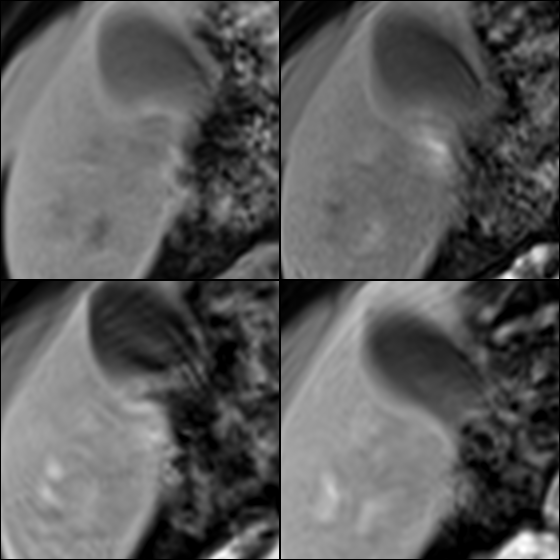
MRI abdomen, liver protocol with an extracellular gadolinium agent, four enlarged views of one part of the liver in one picture.
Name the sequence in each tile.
Tiles from left to right. Upper row: pre-contrast T1; arterial phase. Lower row: portal venous phase; delayed phase.
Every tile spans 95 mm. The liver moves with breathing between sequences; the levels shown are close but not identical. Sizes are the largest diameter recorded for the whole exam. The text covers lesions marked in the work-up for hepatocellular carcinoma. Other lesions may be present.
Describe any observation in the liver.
An 18 mm segment 5 lesion is seen. It is darker than the liver on pre-contrast T1. It shows arterial phase hyperenhancement. It remains hyperintense to the liver in the portal venous phase without washout and shows no capsule. It is about isointense to the liver in the delayed phase. These views pass off its widest part.
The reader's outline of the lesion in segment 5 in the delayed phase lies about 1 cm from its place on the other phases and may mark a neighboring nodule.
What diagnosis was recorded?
18 mm segment 5 lesion. Major LI-RADS features recorded: arterial phase hyperenhancement and washout. LR-5, definitely HCC. Diagnosed as hepatocellular carcinoma on imaging.